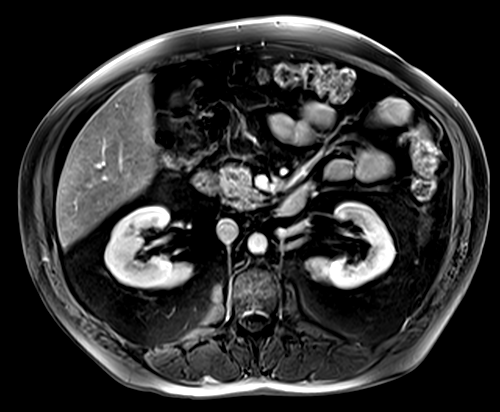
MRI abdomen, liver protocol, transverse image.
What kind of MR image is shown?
Fat-suppressed T1, portal venous phase.
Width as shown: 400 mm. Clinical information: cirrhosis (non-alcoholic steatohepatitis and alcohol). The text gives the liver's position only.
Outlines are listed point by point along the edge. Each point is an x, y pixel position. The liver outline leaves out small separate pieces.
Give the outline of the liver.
Liver outline: (138, 72) (159, 73) (151, 76) (154, 94) (154, 151) (156, 154) (156, 170) (154, 175) (142, 196) (134, 201) (129, 201) (118, 209) (111, 218) (104, 220) (95, 226) (89, 232) (89, 237) (86, 240) (79, 240) (72, 246) (65, 245) (62, 235) (59, 232) (59, 179) (65, 155) (73, 143) (77, 129) (91, 111) (117, 83).